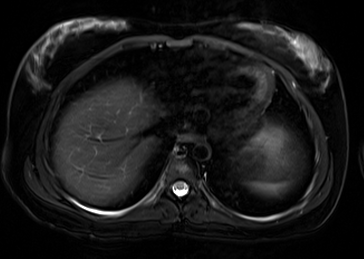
Hepatic MRI, T2 with fat suppression, seven axial slices through the liver from superior to inferior.
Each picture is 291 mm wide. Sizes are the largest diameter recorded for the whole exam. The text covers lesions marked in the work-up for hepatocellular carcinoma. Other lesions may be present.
Image 1
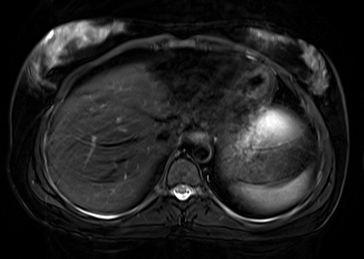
Image 2
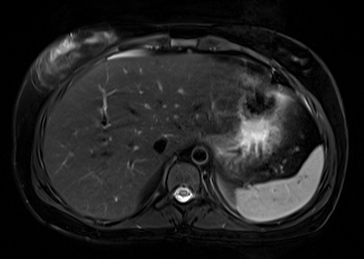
Image 3
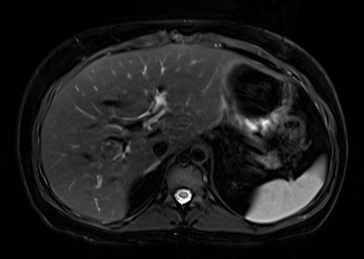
Image 4
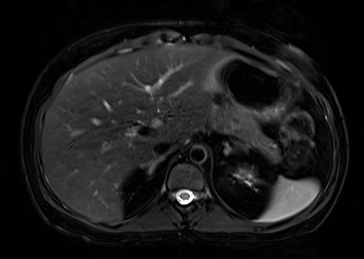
Image 5
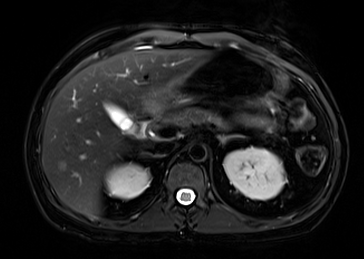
Image 6
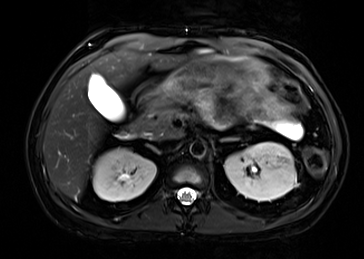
Image 7
- Impression: This patient had no HCC. Chronic liver disease without cirrhosis.